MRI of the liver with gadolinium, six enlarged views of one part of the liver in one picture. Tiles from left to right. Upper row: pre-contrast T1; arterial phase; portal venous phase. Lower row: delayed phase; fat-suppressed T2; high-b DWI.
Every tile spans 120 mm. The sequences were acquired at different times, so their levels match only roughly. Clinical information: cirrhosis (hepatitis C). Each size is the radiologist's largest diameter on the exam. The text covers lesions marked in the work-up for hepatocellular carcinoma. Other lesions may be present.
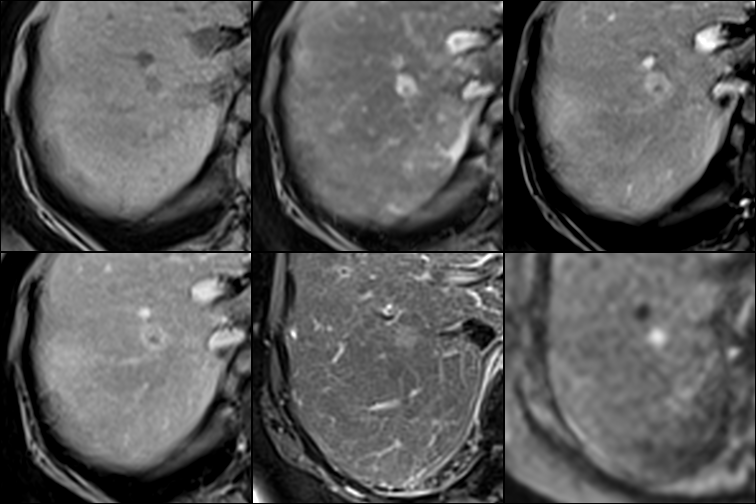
FINDINGS: A 16 mm lesion in segment 8 is seen. It is hypointense on pre-contrast T1. It shows arterial phase hyperenhancement. It stays brighter than the liver in the portal venous phase (no washout) and is bordered by an enhancing capsule. It does not wash out in the delayed phase. It is hyperintense on T2. It has high signal on high b-value diffusion.
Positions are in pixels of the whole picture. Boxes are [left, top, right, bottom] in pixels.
On the pre-contrast T1 tile, the lesion lies within [147, 74, 163, 93].
IMPRESSION: Lesion of 16 mm in segment 8. Recorded diagnosis: HCC.